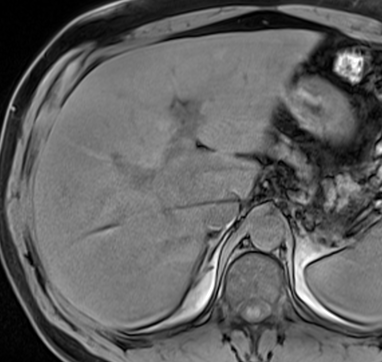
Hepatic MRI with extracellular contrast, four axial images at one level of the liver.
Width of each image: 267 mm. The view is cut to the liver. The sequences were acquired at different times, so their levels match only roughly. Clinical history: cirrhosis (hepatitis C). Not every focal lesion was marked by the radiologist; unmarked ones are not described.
(1/4) Pre-contrast T1 with fat suppression. A 70 mm lesion in segment I has nearly the same signal as the liver on pre-contrast T1.
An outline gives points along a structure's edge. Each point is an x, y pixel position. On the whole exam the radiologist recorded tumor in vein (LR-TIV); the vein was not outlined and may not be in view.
The outline of the lesion in segment I runs through 190,152 250,163 253,171 242,177 239,189 227,189 219,201 196,199 167,203 159,198 155,189 156,177 172,159.
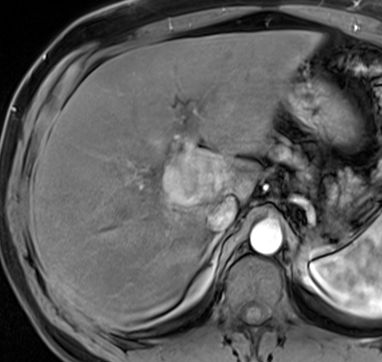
(2/4) Fat-suppressed T1, arterial phase. The lesion in segment I shows arterial phase hyperenhancement. Outline of the lesion in segment I: 186,148 199,148 219,156 238,175 252,184 249,198 228,194 217,204 191,208 169,204 164,192 167,164 179,151.
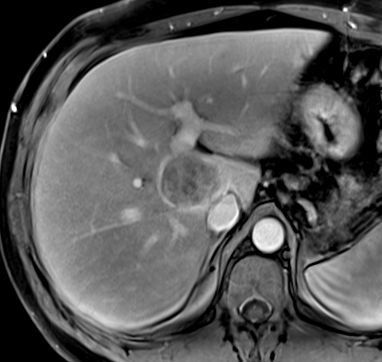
(3/4) Portal venous phase T1 with fat suppression. The lesion in segment I shows washout in the portal venous phase and is bordered by an enhancing capsule. Outline of the lesion in segment I: 179,151 198,152 210,156 219,160 228,172 228,188 206,211 196,213 180,211 170,205 158,192 158,180 164,161.
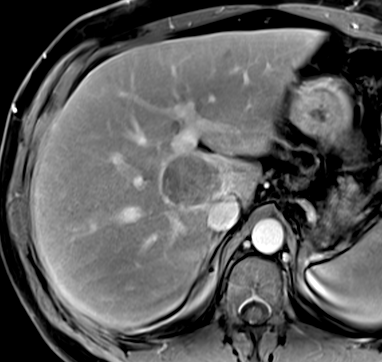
(4/4) T1 fat-sat after contrast, delayed phase. The lesion in segment I washes out in the delayed phase and has an enhancing capsule. The outline of the lesion in segment I runs through 186,152 212,154 228,165 230,182 225,193 220,194 213,201 194,208 172,206 163,198 162,178 164,169 172,159.
Summary: 70 mm lesion in segment I. Also recorded: mosaic architecture. Recorded diagnosis: HCC. Also in view: a 19 mm lesion in segment VII (LR-5, biopsy-proven HCC).